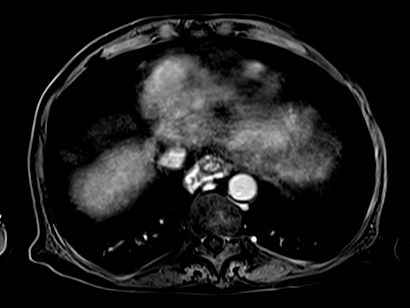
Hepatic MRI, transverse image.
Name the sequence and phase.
Fat-suppressed T1, portal venous phase.
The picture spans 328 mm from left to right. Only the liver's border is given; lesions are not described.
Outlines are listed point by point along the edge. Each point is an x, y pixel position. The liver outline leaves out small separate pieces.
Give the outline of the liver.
The liver's border passes through 176,58 196,59 202,62 230,80 241,90 262,102 270,102 273,104 297,108 307,108 320,114 331,125 331,128 337,138 337,160 334,165 316,177 308,180 294,180 292,178 280,177 264,169 254,168 228,153 221,147 213,144 194,147 191,149 181,143 167,143 160,146 154,153 153,160 151,162 154,175 153,178 131,203 122,209 111,212 107,215 97,215 84,211 78,203 78,181 112,151 133,147 151,135 151,117 142,102 143,82 145,77 163,62.